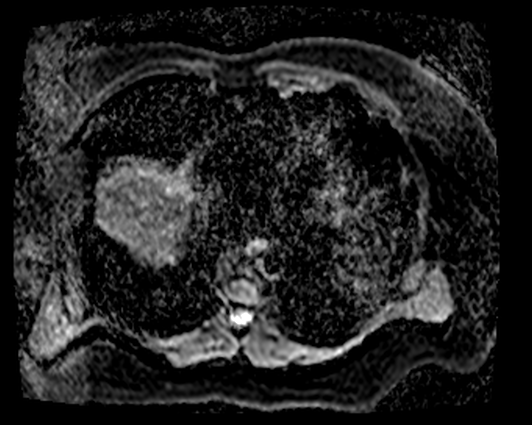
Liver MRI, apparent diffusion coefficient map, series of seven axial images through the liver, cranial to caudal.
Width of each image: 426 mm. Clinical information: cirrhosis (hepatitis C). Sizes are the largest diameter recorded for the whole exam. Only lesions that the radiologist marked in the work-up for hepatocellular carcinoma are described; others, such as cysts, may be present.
(1/7)
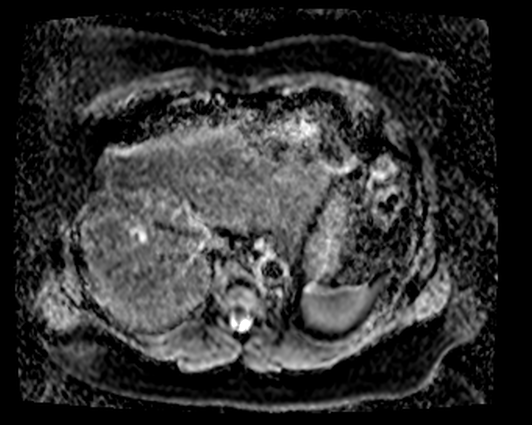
(2/7)
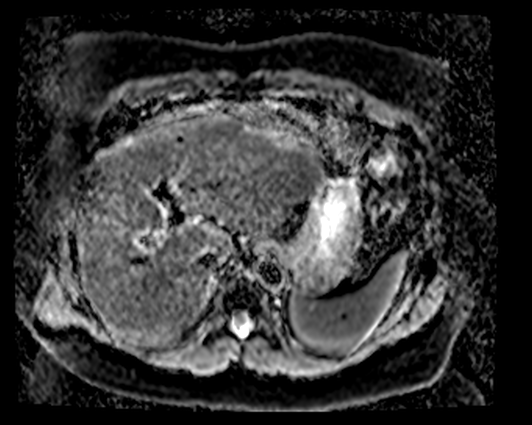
(3/7)
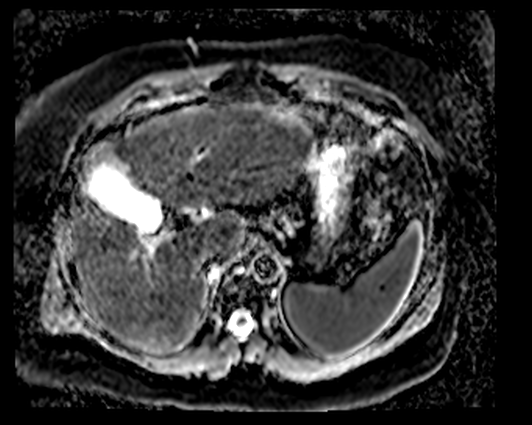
(4/7)
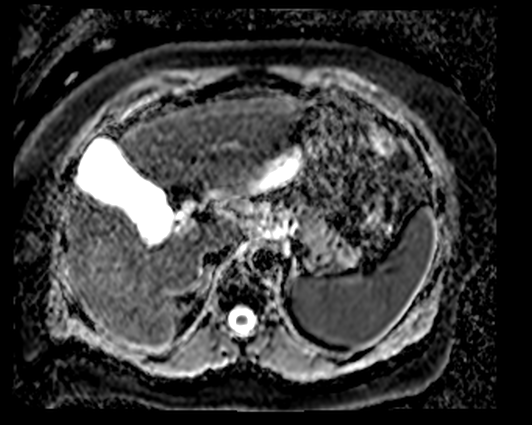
(5/7)
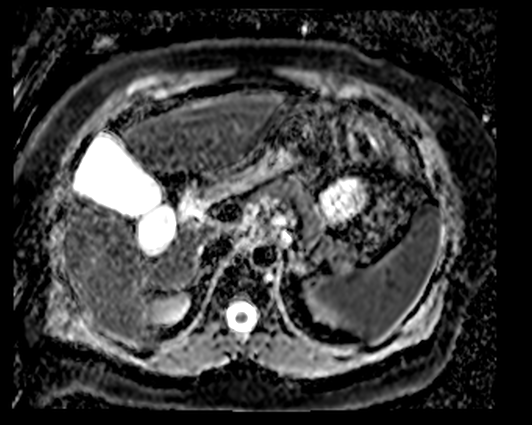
(6/7)
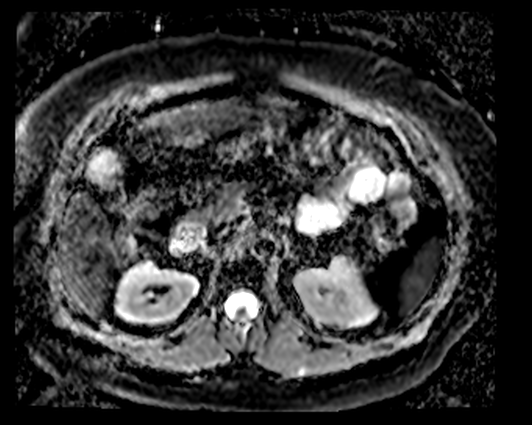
(7/7)
- Impression: No hepatocellular carcinoma was diagnosed in this patient.